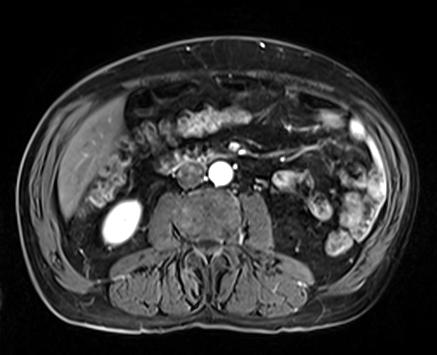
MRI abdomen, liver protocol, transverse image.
Fat-suppressed T1, arterial phase.
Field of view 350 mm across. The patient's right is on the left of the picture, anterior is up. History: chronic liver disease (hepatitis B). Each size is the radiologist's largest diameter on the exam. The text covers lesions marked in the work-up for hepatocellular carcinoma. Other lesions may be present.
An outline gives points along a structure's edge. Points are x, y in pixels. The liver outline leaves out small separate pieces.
The liver's border passes through 121,98 123,98 120,121 121,128 112,142 100,169 78,195 67,215 65,213 60,190 60,175 66,153 72,142 91,117.